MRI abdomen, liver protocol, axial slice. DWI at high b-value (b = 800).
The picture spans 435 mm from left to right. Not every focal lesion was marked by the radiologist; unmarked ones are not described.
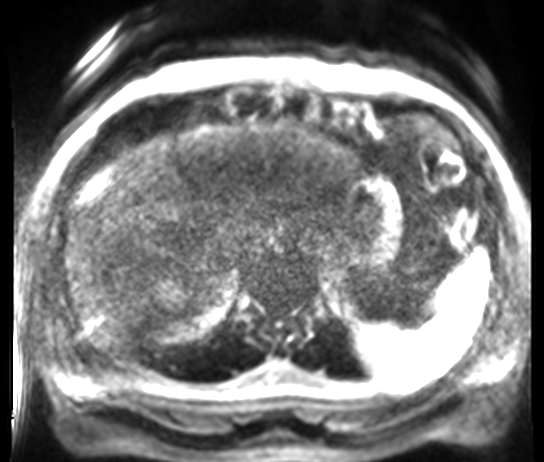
32 mm segment 6 lesion. It has high signal on high b-value diffusion. On the whole exam it was read as LR-5, definitely HCC. Diagnosed as hepatocellular carcinoma on imaging.